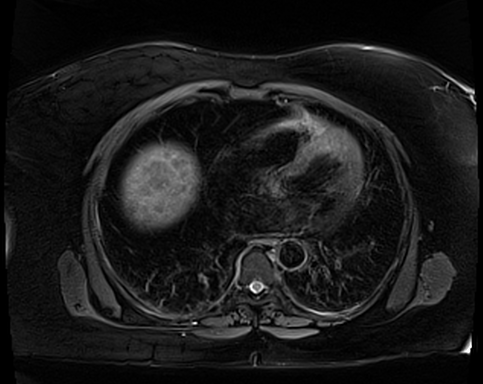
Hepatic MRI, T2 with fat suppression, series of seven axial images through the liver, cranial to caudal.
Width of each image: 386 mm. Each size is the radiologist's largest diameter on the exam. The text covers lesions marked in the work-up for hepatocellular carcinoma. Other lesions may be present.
(1/7)
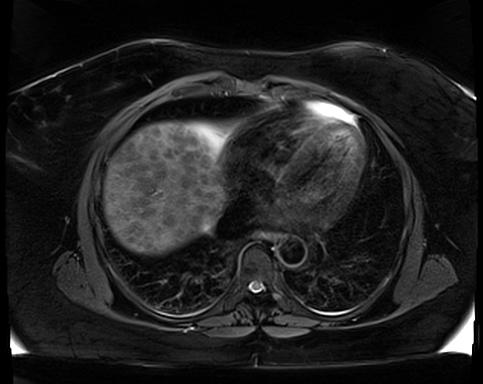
(2/7)
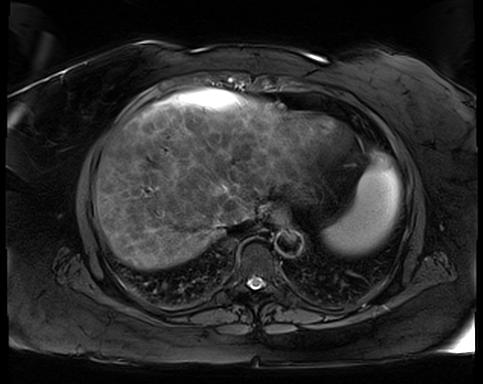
(3/7)
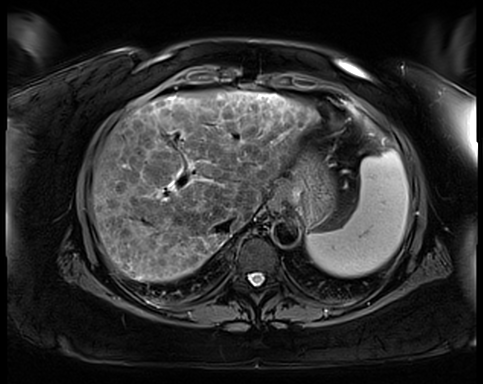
(4/7)
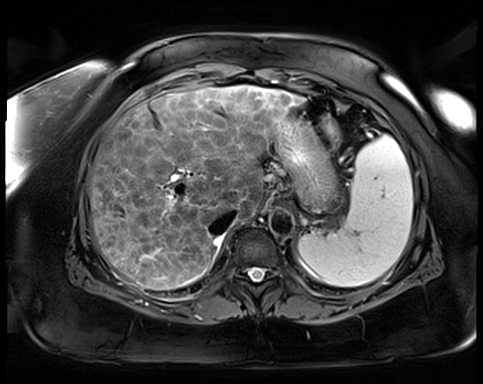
(5/7)
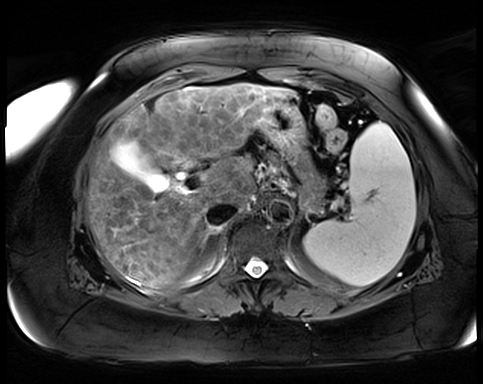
(6/7)
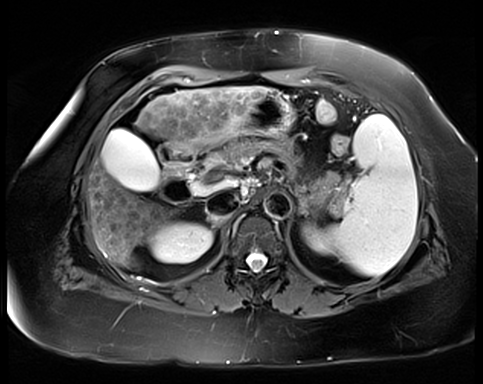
(7/7)
Summary: No HCC was found on this exam. Known cirrhosis.